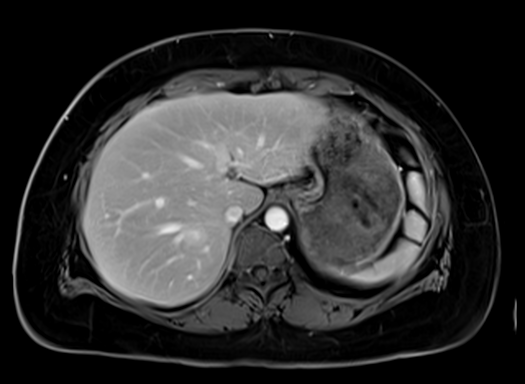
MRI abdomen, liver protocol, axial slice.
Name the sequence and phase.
Fat-suppressed T1, delayed phase.
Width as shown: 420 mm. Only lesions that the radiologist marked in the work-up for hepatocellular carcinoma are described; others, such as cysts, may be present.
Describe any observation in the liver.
21 mm observation in segment VII. It is brighter than the liver in the delayed phase and has no enhancing capsule. The radiologist also recorded washout in the delayed phase, which is hard to see on this image.
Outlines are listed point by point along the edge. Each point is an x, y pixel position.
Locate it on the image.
Outline of the observation: 192,225 201,225 206,232 206,240 199,247 194,247 184,240 184,231 187,227.